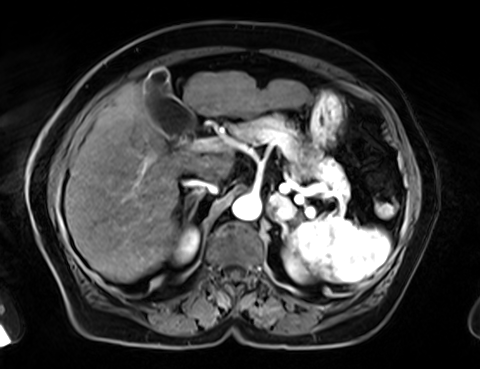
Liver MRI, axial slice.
Fat-suppressed T1, arterial phase.
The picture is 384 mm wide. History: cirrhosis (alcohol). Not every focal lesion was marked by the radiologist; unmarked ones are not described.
- Impression: No HCC was found on this exam.